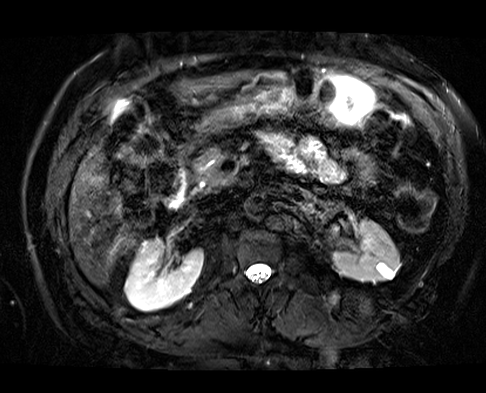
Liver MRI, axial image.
T2 fat-sat.
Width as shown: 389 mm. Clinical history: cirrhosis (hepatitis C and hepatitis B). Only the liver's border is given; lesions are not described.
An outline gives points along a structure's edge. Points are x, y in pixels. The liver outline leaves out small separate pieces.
Liver outline: 101,144 108,161 109,180 110,181 114,177 119,176 115,185 118,192 119,214 126,229 127,238 125,245 114,257 104,275 98,282 86,266 81,256 78,240 78,227 75,219 75,203 89,163. Another part of it: 250,73 234,85 219,90 207,102 195,107 192,103 183,102 176,95 178,93 175,91 175,87 180,82 197,82 207,77 232,77.